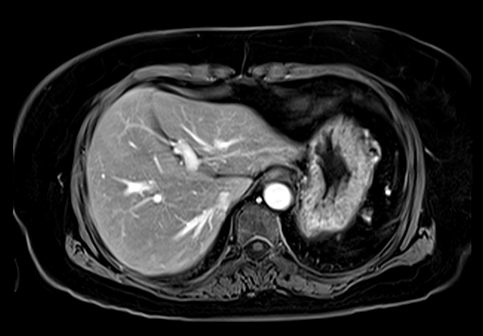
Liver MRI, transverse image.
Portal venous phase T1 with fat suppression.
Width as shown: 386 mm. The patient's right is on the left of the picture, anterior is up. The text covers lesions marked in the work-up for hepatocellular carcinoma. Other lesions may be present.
Conclusion: This patient had no HCC. Chronic liver disease without cirrhosis.
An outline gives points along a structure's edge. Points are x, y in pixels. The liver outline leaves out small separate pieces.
Liver outline: 138,90 151,90 176,99 205,105 246,108 257,116 264,127 280,143 300,151 297,156 286,162 267,163 259,168 254,175 225,172 214,168 186,140 168,134 160,122 154,122 151,129 156,141 169,149 174,162 185,173 203,175 210,179 249,179 238,197 233,197 230,190 218,191 211,208 215,212 224,215 211,242 199,257 171,270 137,269 120,257 99,227 92,198 90,171 95,134 114,106 121,99.